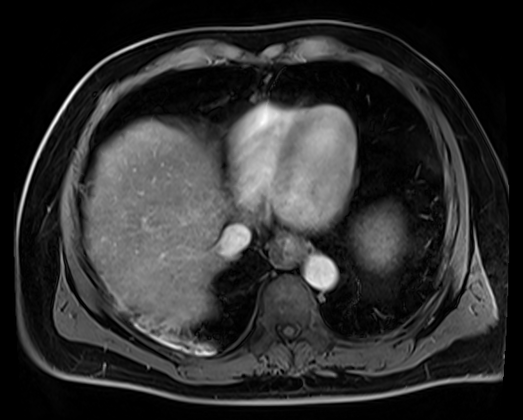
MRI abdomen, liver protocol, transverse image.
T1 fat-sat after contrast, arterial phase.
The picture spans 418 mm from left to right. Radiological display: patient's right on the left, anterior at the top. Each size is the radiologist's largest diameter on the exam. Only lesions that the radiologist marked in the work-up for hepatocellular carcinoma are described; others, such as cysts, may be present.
Findings: This image shows a nodule of 26 mm in segment VIII. It is about isointense to the liver in the arterial phase. This slice passes off its center. The radiologist also recorded arterial phase hyperenhancement, which is hard to see on this image.
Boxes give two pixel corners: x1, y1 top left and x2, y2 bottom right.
Bounding box of the nodule: x1=144 y1=236 x2=165 y2=252.
IMPRESSION: With all sequences, the radiologist's category is LI-RADS category LR-3 (intermediate probability of malignancy). Recorded as a presumed dysplastic nodule; not diagnosed as HCC.